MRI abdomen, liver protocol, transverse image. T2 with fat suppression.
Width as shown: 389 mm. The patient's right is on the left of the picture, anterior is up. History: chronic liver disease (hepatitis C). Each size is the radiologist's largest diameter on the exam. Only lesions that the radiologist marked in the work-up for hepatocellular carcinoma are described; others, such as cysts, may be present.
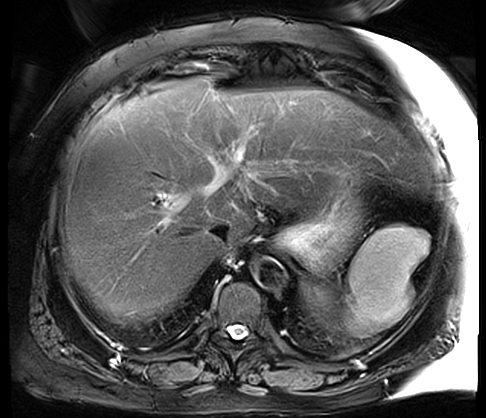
- Impression: This patient had no HCC.
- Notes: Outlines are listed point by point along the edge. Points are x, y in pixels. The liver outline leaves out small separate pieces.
The liver's border passes through (202, 82) (209, 84) (217, 96) (241, 92) (282, 92) (284, 90) (308, 90) (333, 96) (379, 121) (409, 144) (426, 168) (426, 191) (422, 194) (413, 194) (404, 193) (394, 187) (384, 185) (338, 182) (323, 190) (310, 208) (292, 217) (285, 217) (267, 208) (257, 199) (250, 199) (248, 208) (254, 219) (254, 224) (230, 242) (229, 223) (216, 223) (210, 226) (207, 232) (220, 240) (222, 250) (204, 265) (190, 287) (177, 300) (142, 321) (115, 321) (105, 316) (95, 306) (75, 275) (69, 261) (69, 249) (64, 235) (64, 220) (78, 171) (95, 144) (102, 128) (116, 113) (172, 90).